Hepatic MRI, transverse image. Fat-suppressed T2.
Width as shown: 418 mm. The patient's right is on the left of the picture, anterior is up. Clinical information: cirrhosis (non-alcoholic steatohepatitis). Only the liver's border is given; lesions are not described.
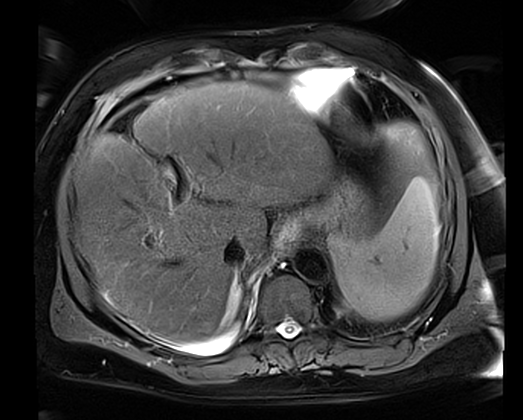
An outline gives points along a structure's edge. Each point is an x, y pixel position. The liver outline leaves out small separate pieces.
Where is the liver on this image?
The outline of the liver runs through 213,86 256,87 275,95 306,115 314,123 330,153 330,177 319,191 308,199 264,205 261,210 266,223 266,233 263,241 256,248 249,249 238,235 233,234 231,236 222,252 222,261 232,270 231,288 226,296 225,309 216,326 205,337 197,341 184,341 164,336 146,328 120,309 99,284 79,225 78,183 90,154 107,139 119,139 129,144 167,174 171,183 171,200 168,213 173,215 181,210 191,198 191,176 186,170 185,164 176,156 168,153 152,152 142,145 134,130 143,114 157,104 185,93.